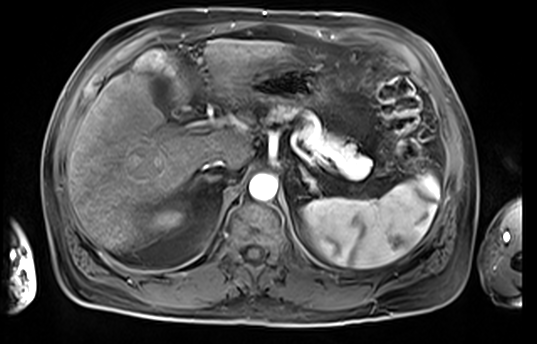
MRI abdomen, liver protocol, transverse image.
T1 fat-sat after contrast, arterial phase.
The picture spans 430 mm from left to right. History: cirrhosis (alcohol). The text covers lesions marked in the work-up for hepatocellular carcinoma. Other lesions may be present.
FINDINGS: There is a 34 mm segment 5 mass. It is about isointense to the liver in the arterial phase. Arterial phase hyperenhancement was recorded for this lesion but is not obvious on this image.
Summary: Reading of the full exam: LI-RADS LR-5. Tissue diagnosis: well differentiated HCC.